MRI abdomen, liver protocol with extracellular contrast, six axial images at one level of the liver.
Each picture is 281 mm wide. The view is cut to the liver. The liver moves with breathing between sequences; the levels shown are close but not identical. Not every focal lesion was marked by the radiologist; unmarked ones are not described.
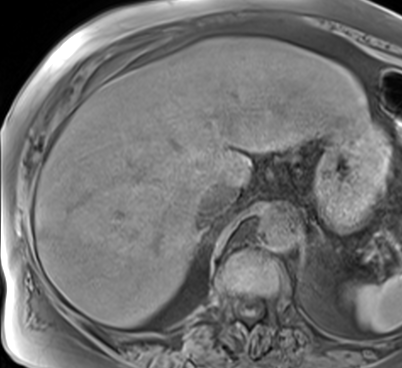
1. Unenhanced T1 fat-sat. A 13 mm nodule in segment 8 has nearly the same signal as the liver on pre-contrast T1.
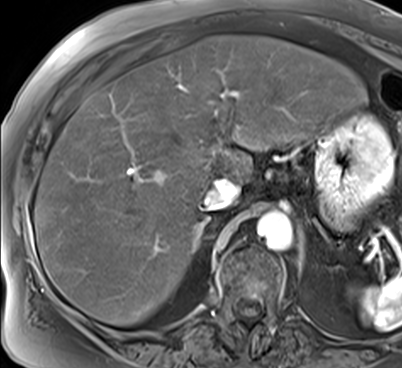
2. Arterial phase T1 with fat suppression. The nodule in segment 8 shows arterial phase hyperenhancement.
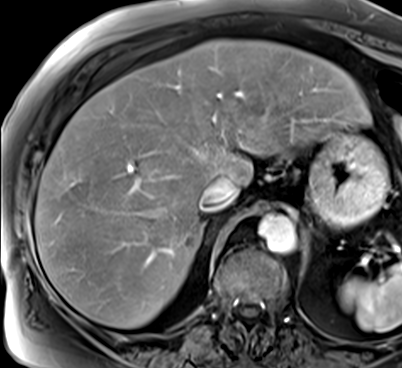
3. Fat-suppressed T1, portal venous phase. The nodule in segment 8 has nearly the same signal as the liver in the portal venous phase and has an enhancing capsule.
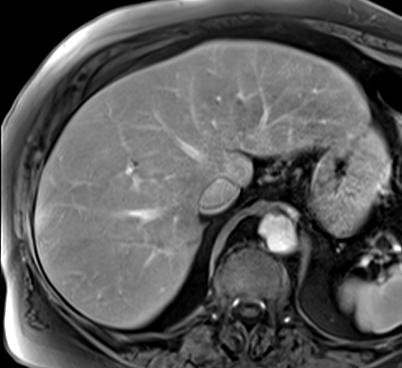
4. T1 fat-sat after contrast, delayed phase. The nodule in segment 8 shows washout in the delayed phase and has an enhancing capsule.
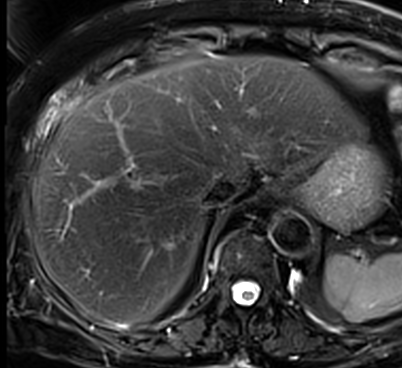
5. Fat-suppressed T2. The nodule in segment 8 is mildly hyperintense on T2.
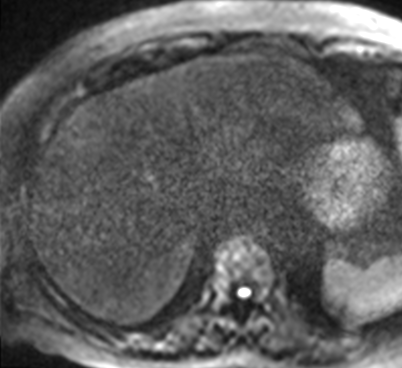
6. Diffusion-weighted, high b-value (b = 800 s/mm²). The nodule in segment 8 has no correlate on high b-value diffusion.
Conclusion: 13 mm nodule in segment 8. Major features: arterial phase hyperenhancement, washout and an enhancing capsule. Further features on the exam: fat in the lesion. LI-RADS category LR-5 (definitely HCC). Diagnosed as hepatocellular carcinoma on imaging. Another marked finding is a 12 mm segment 6 nodule (LR-5, HCC by imaging).